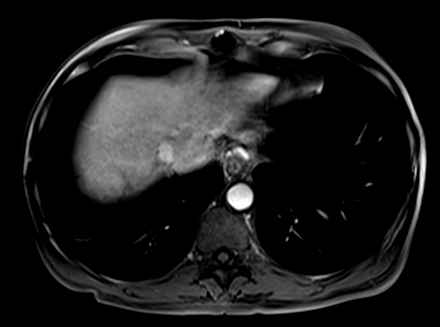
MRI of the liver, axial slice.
Portal venous phase T1 with fat suppression.
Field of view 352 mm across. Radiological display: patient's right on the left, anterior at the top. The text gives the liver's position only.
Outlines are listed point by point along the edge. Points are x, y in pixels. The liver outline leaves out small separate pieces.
The liver's border passes through 200,65 205,65 211,71 216,84 219,87 227,89 244,102 247,113 241,131 232,138 231,141 224,145 208,162 202,163 192,170 173,170 171,172 166,172 158,177 145,190 129,199 103,199 99,197 84,180 79,168 79,139 81,137 81,131 99,92 110,80 118,77 125,77 127,75 180,74 182,72 195,69.